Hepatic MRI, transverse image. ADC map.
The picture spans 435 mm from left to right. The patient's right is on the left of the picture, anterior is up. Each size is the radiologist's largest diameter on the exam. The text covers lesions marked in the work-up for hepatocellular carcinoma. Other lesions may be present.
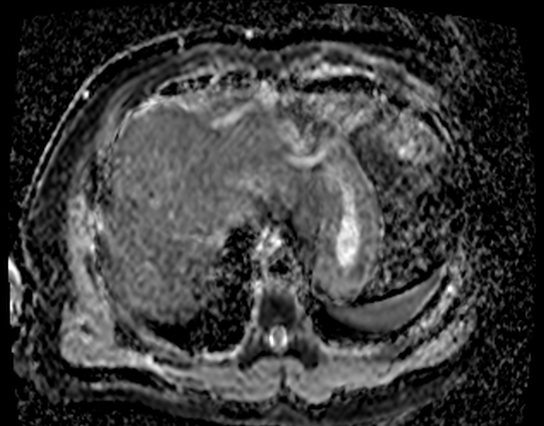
- Impression: No hepatocellular carcinoma was diagnosed in this patient. Background: cirrhosis.